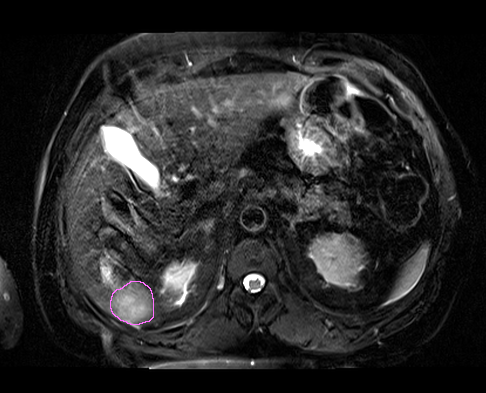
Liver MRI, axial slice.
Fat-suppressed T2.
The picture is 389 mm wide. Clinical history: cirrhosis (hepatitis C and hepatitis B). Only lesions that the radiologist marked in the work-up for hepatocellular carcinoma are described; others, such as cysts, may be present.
Description: A lesion of 50 mm in segments VI and VII is seen. It is brighter than the liver on T2. It is cut away from its widest part here.
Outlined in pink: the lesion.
Impression: On the whole exam it was read as LR-5 (definitely HCC). HCC by imaging criteria.